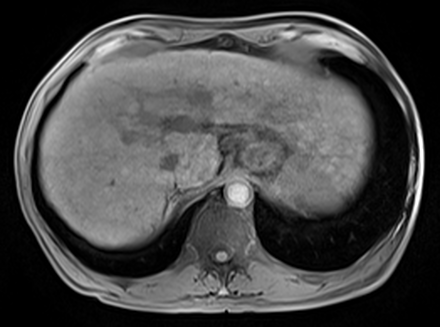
MRI of the liver, transverse image.
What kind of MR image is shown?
Fat-suppressed T1 before contrast.
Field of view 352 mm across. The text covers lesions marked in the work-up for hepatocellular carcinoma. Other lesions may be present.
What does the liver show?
1.7 cm observation in segment I. It has nearly the same signal as the liver on pre-contrast T1.
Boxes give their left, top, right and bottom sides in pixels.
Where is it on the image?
Position of the observation: left=198, top=168, right=209, bottom=180.
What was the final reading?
With all sequences, the radiologist's category is LR-5 (definitely HCC). Diagnosed as hepatocellular carcinoma on imaging.